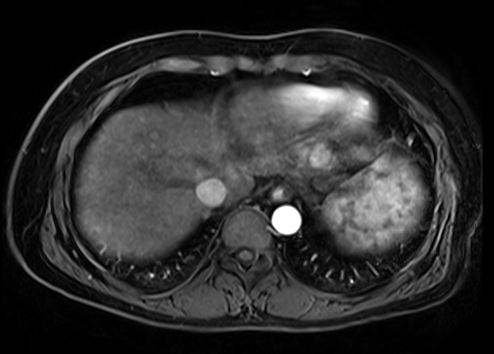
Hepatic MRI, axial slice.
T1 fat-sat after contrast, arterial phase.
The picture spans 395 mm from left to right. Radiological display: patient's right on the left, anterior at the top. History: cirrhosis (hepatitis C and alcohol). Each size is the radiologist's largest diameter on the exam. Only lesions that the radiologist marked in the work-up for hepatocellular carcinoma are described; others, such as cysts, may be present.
37 mm lesion in segment 2. It shows arterial phase hyperenhancement. This slice passes off its center.
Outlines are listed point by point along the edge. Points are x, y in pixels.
Outline of the lesion: 321,144 323,144 333,156 332,163 328,167 321,168 309,165 302,160 300,157 300,151 302,147. With all sequences, the radiologist's category is LI-RADS LR-5. Diagnosed as hepatocellular carcinoma on imaging.